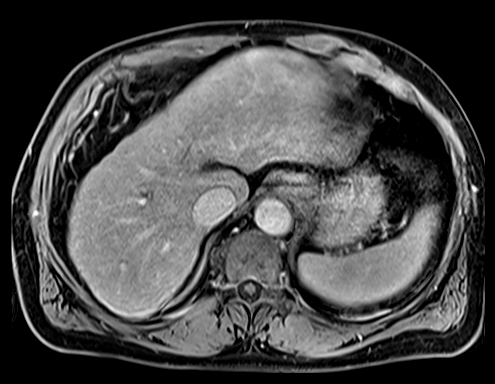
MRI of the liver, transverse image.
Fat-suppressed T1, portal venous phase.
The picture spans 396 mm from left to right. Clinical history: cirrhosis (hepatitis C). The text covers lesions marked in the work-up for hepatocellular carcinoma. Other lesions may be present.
Findings: Observation of 21 mm in segment VI. It has nearly the same signal as the liver in the portal venous phase. Washout in the portal venous phase was recorded for this lesion and is subtle at most on this image.
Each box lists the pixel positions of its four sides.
Position of the observation: left=161, top=194, right=179, bottom=215.